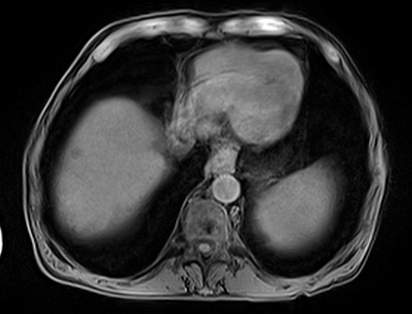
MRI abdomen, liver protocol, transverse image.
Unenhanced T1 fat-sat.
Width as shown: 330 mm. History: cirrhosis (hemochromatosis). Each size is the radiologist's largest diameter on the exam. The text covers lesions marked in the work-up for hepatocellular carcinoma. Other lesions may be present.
A 12 mm segment VII nodule is seen. It has low signal on pre-contrast T1.
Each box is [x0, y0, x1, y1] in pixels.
Position of the nodule: [71, 148, 82, 159]. Reading of the full exam: LI-RADS LR-4. Recorded as a presumed dysplastic nodule; not diagnosed as HCC.